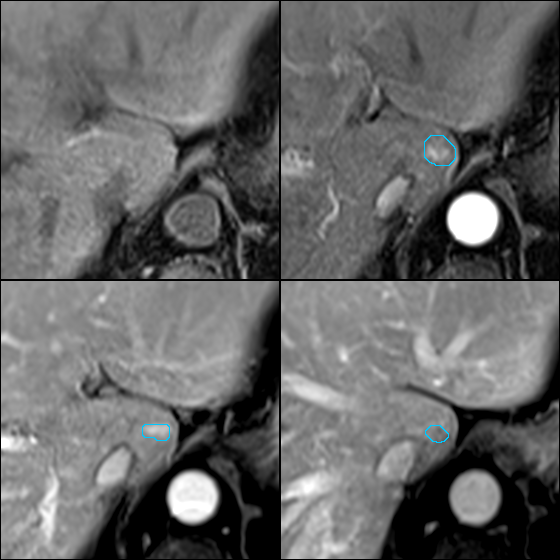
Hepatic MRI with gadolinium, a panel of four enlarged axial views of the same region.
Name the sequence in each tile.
Tiles from left to right. Upper row: pre-contrast T1; arterial phase. Lower row: portal venous phase; delayed phase.
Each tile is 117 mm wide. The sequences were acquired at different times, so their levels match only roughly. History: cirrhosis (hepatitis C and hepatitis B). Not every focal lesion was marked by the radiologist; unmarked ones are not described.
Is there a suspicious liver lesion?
An observation of 14 mm in segment 1 is seen. It enhances more than the liver in the arterial phase. It remains hyperintense to the liver in the portal venous phase without washout and shows no capsule. It has nearly the same signal as the liver in the delayed phase. It cannot be told from the liver on pre-contrast T1. It is cut away from its widest part on these views.
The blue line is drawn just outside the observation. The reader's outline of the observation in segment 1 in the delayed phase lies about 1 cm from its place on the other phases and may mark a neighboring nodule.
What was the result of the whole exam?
Observation of 14 mm in segment 1. Major LI-RADS features recorded: arterial phase hyperenhancement and washout. LR-5, definitely HCC. Diagnosed as hepatocellular carcinoma on imaging.